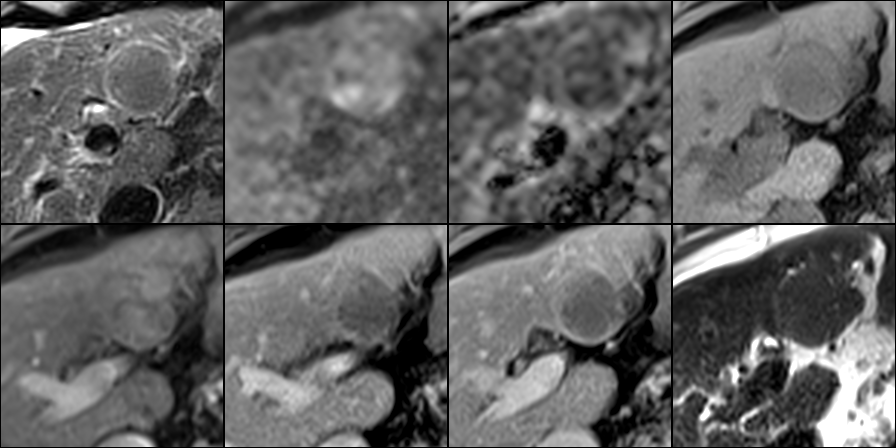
Liver MRI with an extracellular gadolinium agent, a panel of eight enlarged axial views of the same region.
Top row, left to right: fat-suppressed T2; high-b DWI; ADC map; pre-contrast T1. Bottom row: arterial phase; portal venous phase; delayed phase; T2 HASTE.
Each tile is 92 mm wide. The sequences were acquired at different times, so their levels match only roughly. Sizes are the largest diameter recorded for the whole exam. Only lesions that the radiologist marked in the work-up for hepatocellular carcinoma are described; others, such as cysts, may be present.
An observation of 4.4 cm in segment 4 is seen. It is visible on T2. It is brighter than the liver on high b-value diffusion. It is dark on the ADC map. It is darker than the liver on pre-contrast T1. It shows arterial phase hyperenhancement. It shows washout in the portal venous phase. It is darker than the liver in the delayed phase (washout). An enhancing capsule was recorded for this lesion.
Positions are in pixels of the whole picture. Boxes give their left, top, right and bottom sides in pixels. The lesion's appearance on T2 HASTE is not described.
On the pre-contrast T1 tile, the observation lies within left=776, top=42, right=865, bottom=119. Further features on the exam: fat in the lesion. LI-RADS LR-5. HCC by imaging criteria.